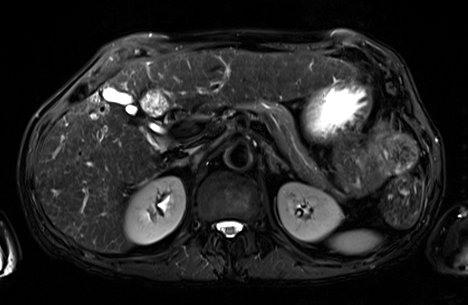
Hepatic MRI, axial image.
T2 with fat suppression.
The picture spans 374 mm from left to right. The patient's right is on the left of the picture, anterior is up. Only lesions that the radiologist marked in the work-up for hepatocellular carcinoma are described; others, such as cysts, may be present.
This image shows a 2.6 cm nodule in segment 3. It is brighter than the liver on T2.
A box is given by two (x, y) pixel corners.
Bounding box of the nodule: (141, 88)-(170, 117).